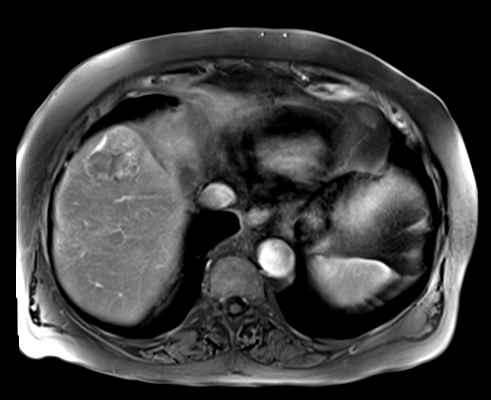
MRI of the liver, axial image.
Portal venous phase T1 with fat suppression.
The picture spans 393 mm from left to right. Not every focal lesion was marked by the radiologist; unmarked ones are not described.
57 mm lesion in segment 8. It is about isointense to the liver in the portal venous phase and is bordered by an enhancing capsule. Washout in the portal venous phase was recorded for this lesion and is subtle at most on this image.
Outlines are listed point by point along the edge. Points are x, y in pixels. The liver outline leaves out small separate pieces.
With all sequences, the radiologist's category is LI-RADS category LR-5 (definitely HCC). Diagnosed as hepatocellular carcinoma on imaging.
The outline of the liver runs through 175,101 198,102 229,133 214,160 213,166 208,172 202,186 196,193 196,198 193,202 189,216 189,222 184,233 184,238 181,242 180,251 165,281 162,283 161,289 153,306 152,313 143,325 138,325 136,327 118,327 116,325 103,324 80,312 73,305 58,279 58,209 62,175 68,160 74,154 76,149 98,127 103,124 114,123 116,121 125,120 129,117 135,117 139,114 143,114.